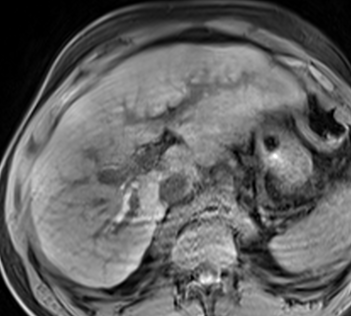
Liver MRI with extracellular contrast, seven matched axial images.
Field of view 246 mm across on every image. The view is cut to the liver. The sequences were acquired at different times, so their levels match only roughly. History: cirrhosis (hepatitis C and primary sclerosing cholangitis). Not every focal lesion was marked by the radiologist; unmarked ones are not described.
1. Pre-contrast T1 with fat suppression.
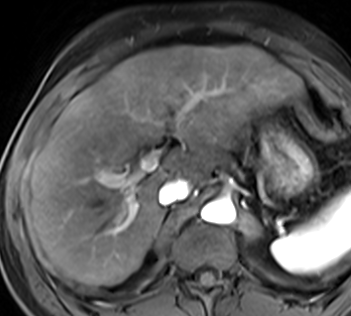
2. T1 fat-sat after contrast, arterial phase.
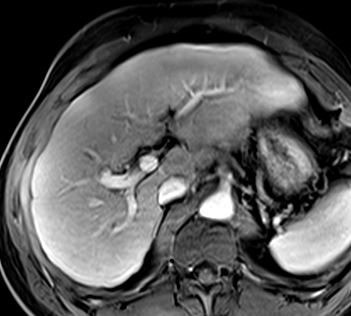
3. T1 fat-sat after contrast, portal venous phase.
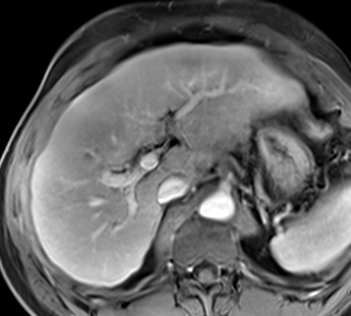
4. Delayed phase T1 with fat suppression.
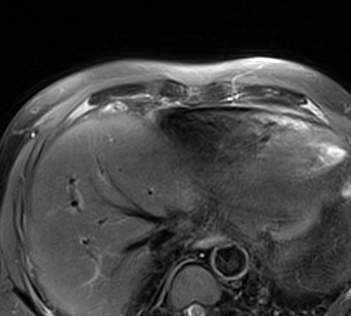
5. T2 fat-sat.
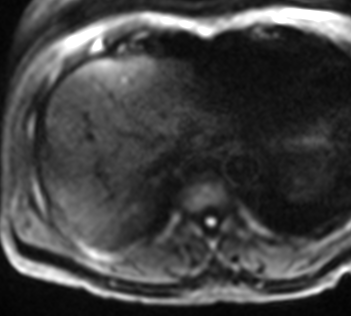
6. Diffusion-weighted, high b-value (b = 800 s/mm²).
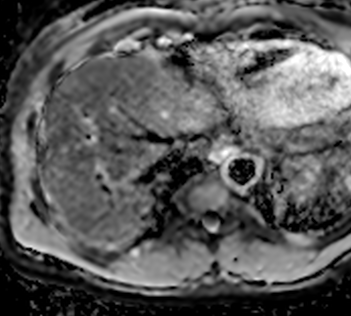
7. ADC map.
IMPRESSION: No HCC was found on this exam.